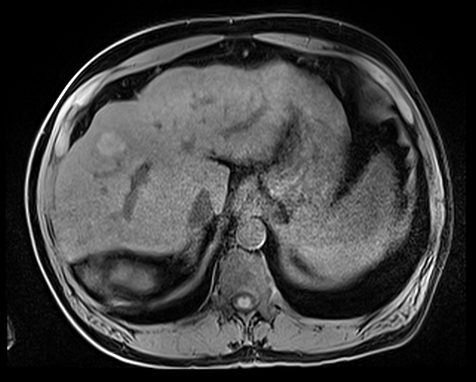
MRI of the liver, axial image.
Pre-contrast T1 with fat suppression.
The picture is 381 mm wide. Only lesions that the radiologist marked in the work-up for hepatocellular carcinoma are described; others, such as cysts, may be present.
{"findings": "A 2.8 cm observation in segment 8 is seen. It is slightly brighter than the liver on pre-contrast T1.",
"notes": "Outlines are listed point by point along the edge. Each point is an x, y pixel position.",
"position": "The outline of the observation runs through 111,132 115,132 120,137 123,143 123,149 112,154 101,153 96,143 104,133."}